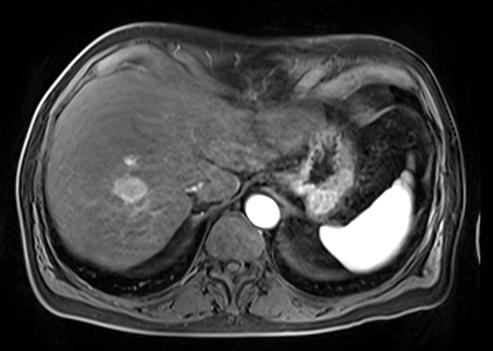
MRI of the liver, axial slice.
T1 fat-sat after contrast, arterial phase.
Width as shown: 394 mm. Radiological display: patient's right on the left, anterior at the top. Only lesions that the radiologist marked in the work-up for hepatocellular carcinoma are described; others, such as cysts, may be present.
- Findings: Lesion of 30 mm in segment 7. It enhances more than the liver in the arterial phase.
- Impression: Reading of the full exam: LR-5, definitely HCC. Biopsy showed poorly differentiated hepatocellular carcinoma.